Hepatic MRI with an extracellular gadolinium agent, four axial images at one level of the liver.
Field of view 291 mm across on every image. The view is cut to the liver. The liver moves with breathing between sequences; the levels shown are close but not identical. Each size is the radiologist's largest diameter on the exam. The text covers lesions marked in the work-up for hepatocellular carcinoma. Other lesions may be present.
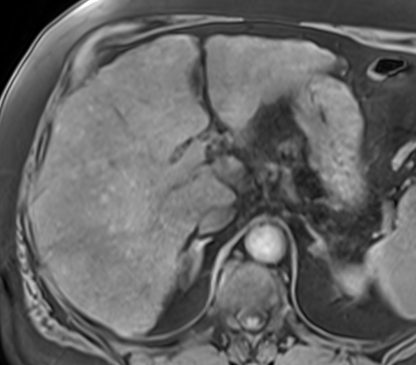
(1/4) Unenhanced T1 fat-sat. The observation of 11 mm in segment 7 cannot be told from the liver on pre-contrast T1.
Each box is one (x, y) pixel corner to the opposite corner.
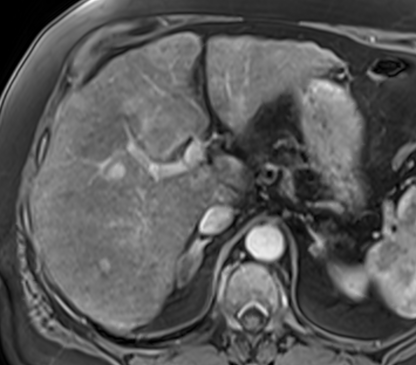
(2/4) Arterial phase T1 with fat suppression. The observation in segment 7 enhances more than the liver in the arterial phase. Bounding box of the observation in segment 7: (100, 259) to (109, 270).
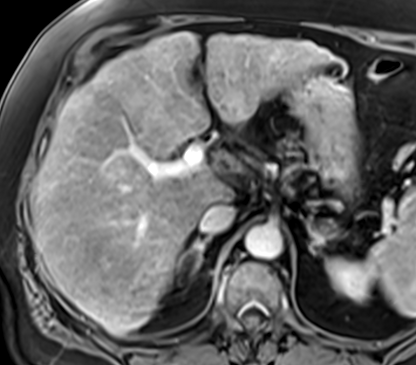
(3/4) Portal venous phase T1 with fat suppression. The observation in segment 7 does not wash out in the portal venous phase and shows no capsule. The observation in segment 7 lies within (100, 259) to (108, 269).
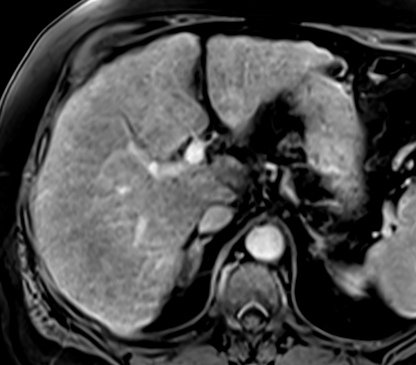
(4/4) T1 fat-sat after contrast, delayed phase. The observation in segment 7 cannot be told from the liver in the delayed phase.
{"findings": "Seen only after contrast and without washout or capsule, it fits nodule-like arterial phase hyperenhancement (NAPH).", "impression": "11 mm observation in segment 7. Major LI-RADS features recorded: arterial phase hyperenhancement. LR-3 (intermediate probability of malignancy). Recorded as a presumed dysplastic nodule; not diagnosed as HCC. A further 25 mm observation in segment 3 is also in view (LR-5, HCC by imaging). Also in view: a 14 mm observation in segment 5 (LR-5, HCC by imaging). Another marked finding is an observation of 15 mm in segment 4 (LR-4, presumed dysplastic nodule)."}